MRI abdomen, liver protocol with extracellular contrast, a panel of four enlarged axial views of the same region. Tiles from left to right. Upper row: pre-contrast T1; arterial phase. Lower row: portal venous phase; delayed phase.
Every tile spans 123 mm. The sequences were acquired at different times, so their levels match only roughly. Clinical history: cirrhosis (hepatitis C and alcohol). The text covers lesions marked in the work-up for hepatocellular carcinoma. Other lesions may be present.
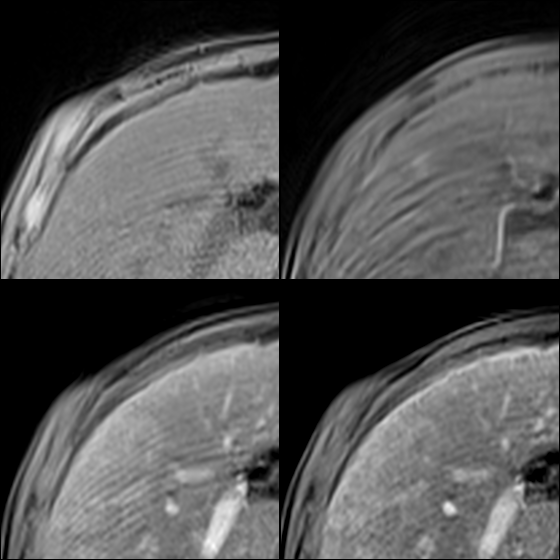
- Findings: A nodule of 22 mm in segment V is seen. It shows arterial phase hyperenhancement. It has nearly the same signal as the liver in the portal venous phase and has an enhancing capsule. It is partly darker than the liver in the delayed phase (subtle washout). It is not visible on pre-contrast T1. These views pass off its widest part.
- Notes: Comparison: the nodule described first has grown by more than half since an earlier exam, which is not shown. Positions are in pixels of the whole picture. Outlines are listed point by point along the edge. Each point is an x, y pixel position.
- Position: Outline of the nodule on the portal venous phase tile: 146,424 155,430 155,438 146,452 135,452 132,449 132,438 137,427.
- Impression: 22 mm segment V nodule. LI-RADS category LR-5 (definitely HCC). Biopsy showed poorly differentiated hepatocellular carcinoma.